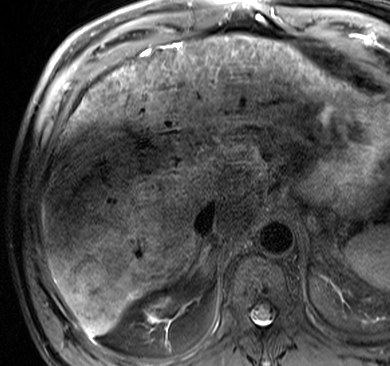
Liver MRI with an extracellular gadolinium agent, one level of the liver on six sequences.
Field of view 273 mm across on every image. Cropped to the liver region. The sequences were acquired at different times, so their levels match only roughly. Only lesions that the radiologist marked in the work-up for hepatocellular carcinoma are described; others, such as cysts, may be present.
Image 1: T2 with fat suppression.
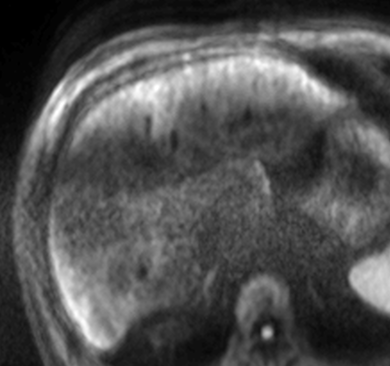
Image 2: Diffusion-weighted, high b-value, b600.
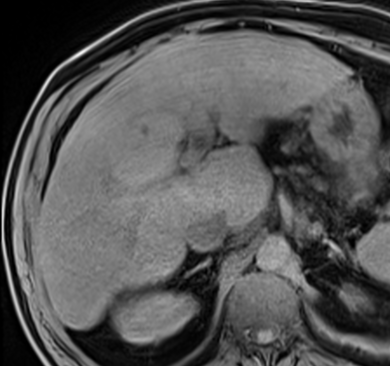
Image 3: Unenhanced T1 fat-sat.
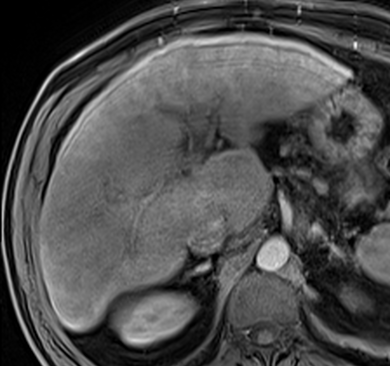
Image 4: Fat-suppressed T1, arterial phase.
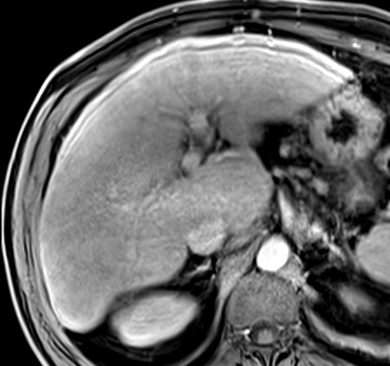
Image 5: Portal venous phase T1 with fat suppression.
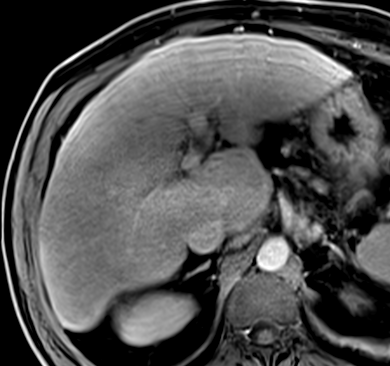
Image 6: Delayed phase T1 with fat suppression.
Conclusion: No hepatocellular carcinoma was diagnosed in this patient. Background: cirrhosis.